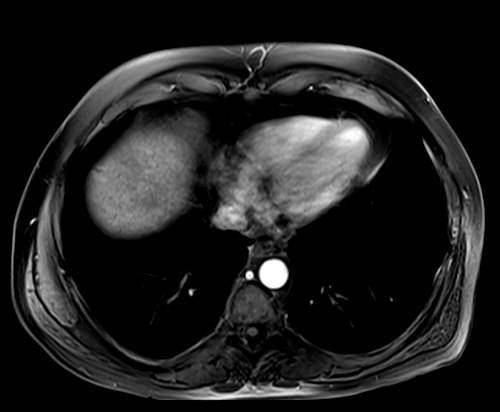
Hepatic MRI, axial slice.
T1 fat-sat after contrast, portal venous phase.
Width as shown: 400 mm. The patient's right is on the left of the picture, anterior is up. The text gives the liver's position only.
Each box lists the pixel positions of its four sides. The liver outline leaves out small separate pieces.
The liver lies within left=80, top=102, right=236, bottom=243.